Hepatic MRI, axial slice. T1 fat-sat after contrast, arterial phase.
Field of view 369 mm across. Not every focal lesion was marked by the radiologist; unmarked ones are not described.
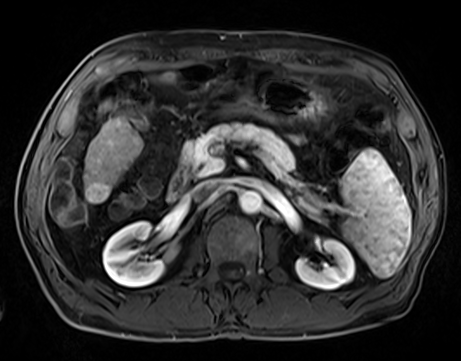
23 mm nodule in segment VI. It shows arterial phase hyperenhancement.
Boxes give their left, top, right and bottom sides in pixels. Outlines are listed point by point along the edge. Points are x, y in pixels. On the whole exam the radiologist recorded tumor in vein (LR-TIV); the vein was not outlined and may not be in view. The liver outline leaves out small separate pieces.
Position of the nodule: left=86, top=185, right=111, bottom=203. Recorded diagnosis: HCC.
Liver outline: (118, 119) (123, 119) (131, 133) (138, 136) (142, 143) (142, 148) (132, 162) (121, 171) (105, 200) (93, 205) (87, 200) (84, 192) (84, 176) (86, 172) (88, 151) (91, 144) (97, 139) (103, 128) (110, 121).